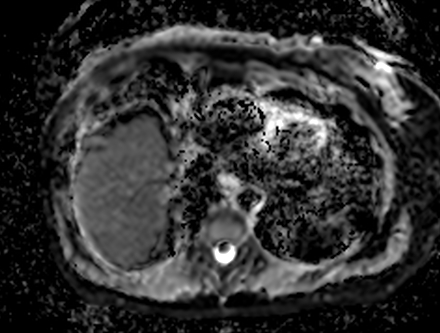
Hepatic MRI, ADC map, series of seven axial images through the liver, cranial to caudal.
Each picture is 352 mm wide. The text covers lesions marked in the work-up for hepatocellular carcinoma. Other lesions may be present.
Image 1 of 7
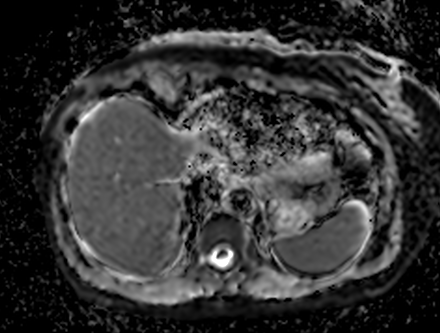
Image 2 of 7
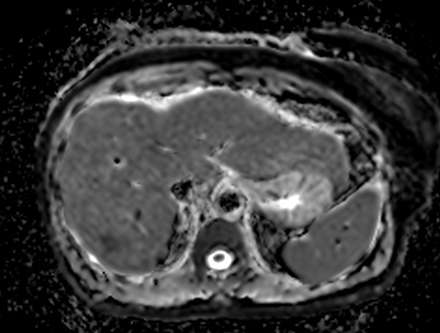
Image 3 of 7: A 30 mm segment 7 lesion is dark on the ADC map.
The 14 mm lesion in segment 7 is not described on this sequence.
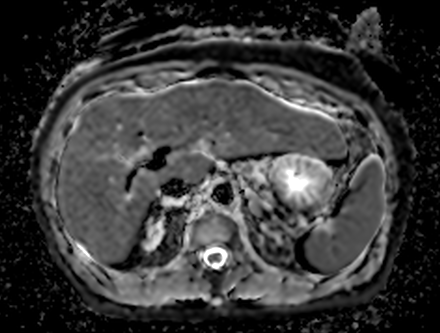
Image 4 of 7
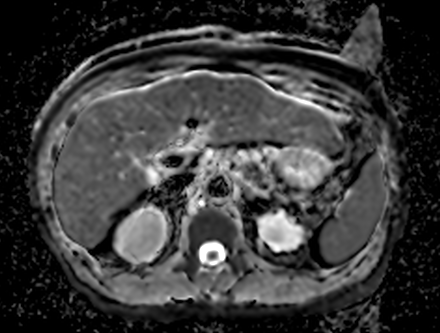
Image 5 of 7
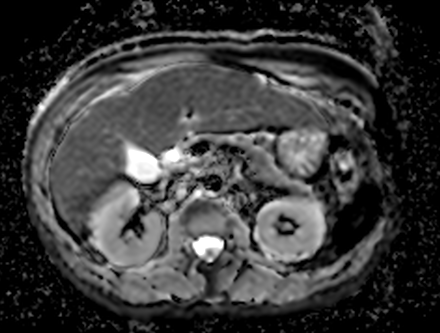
Image 6 of 7
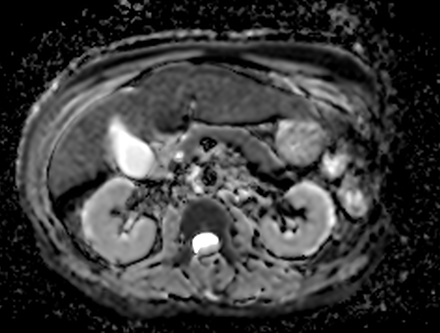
Image 7 of 7
IMPRESSION: Two lesions marked on this exam: lesion of 30 mm in segment 7, LR-5, HCC by imaging; lesion of 14 mm in segment 7, LR-5, HCC by imaging. Multiple tumors, early stage by the Barcelona criteria. Background: cirrhosis. Background liver as recorded for the exam: moderate cirrhotic distortion.